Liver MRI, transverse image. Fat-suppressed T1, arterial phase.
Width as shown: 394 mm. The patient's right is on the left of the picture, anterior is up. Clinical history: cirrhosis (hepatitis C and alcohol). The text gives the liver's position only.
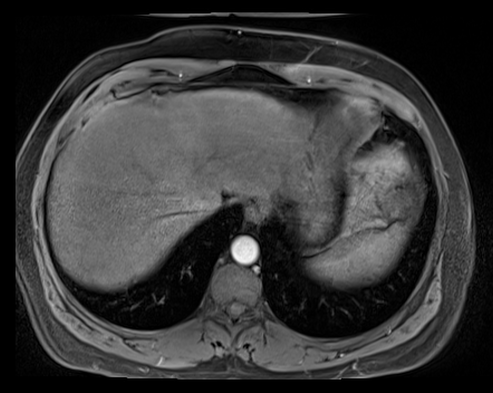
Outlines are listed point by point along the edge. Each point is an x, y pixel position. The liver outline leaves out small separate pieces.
Liver outline: 218,90 236,90 241,93 258,94 276,101 289,103 306,114 308,117 311,140 306,172 302,180 292,187 265,198 246,198 222,203 205,216 186,235 178,239 150,273 127,284 114,287 100,287 90,284 79,277 60,257 55,239 55,219 53,216 52,203 52,170 58,147 62,139 72,128 87,116 115,101 209,93.